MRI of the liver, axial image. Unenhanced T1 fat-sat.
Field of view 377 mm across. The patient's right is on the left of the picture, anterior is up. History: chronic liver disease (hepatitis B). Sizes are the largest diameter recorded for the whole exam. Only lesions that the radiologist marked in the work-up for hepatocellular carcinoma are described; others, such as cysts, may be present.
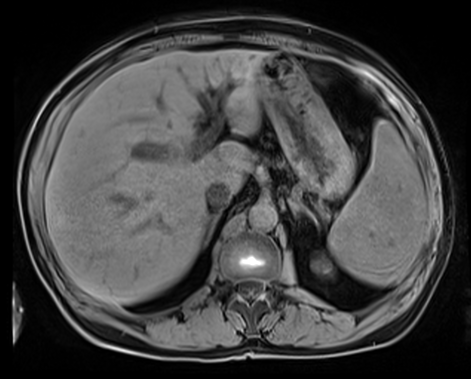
This patient had no HCC.